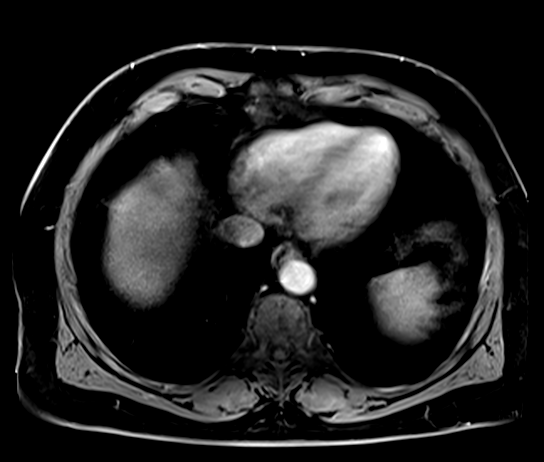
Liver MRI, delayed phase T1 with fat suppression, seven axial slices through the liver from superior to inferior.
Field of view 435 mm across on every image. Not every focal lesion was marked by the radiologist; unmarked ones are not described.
(1/7)
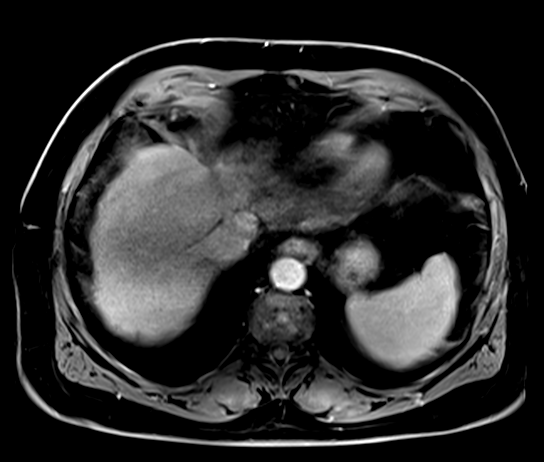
(2/7)
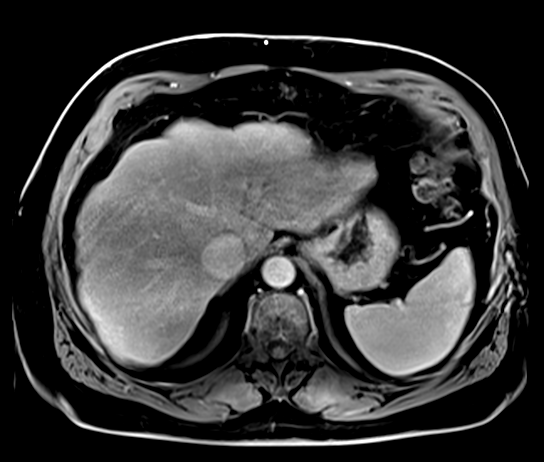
(3/7)
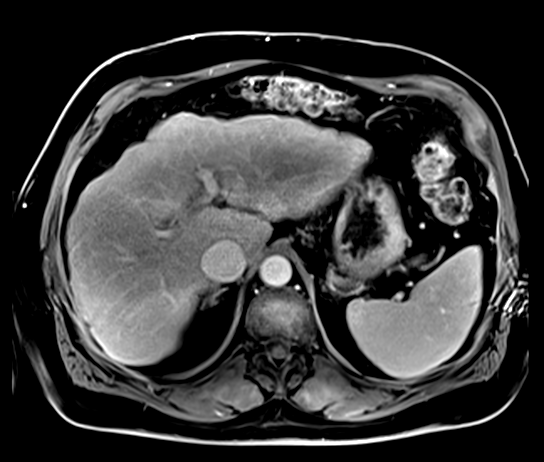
(4/7)
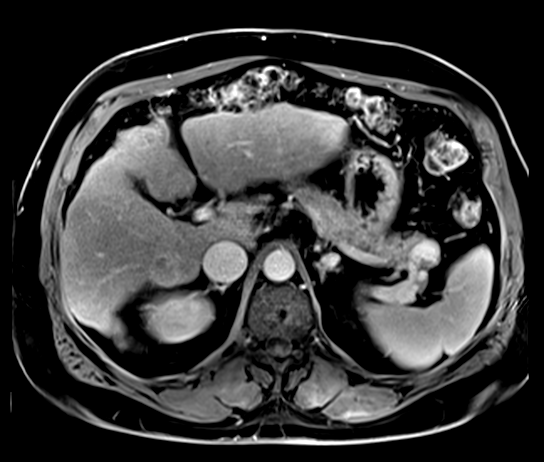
(5/7) A 32 mm lesion in segment 6 is about isointense to the liver in the delayed phase and is bordered by an enhancing capsule.
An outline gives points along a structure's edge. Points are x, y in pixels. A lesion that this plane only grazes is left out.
Outline of the lesion: 166,252 172,252 179,258 177,266 177,273 179,275 172,286 160,285 149,269 156,256 163,255.
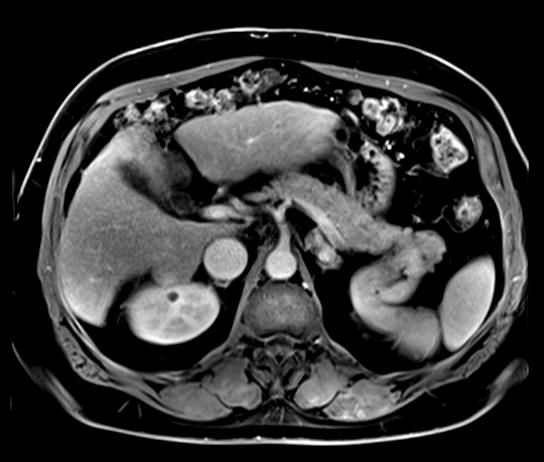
(6/7)
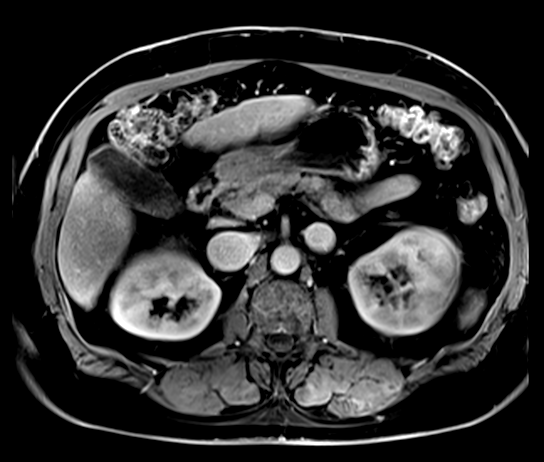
(7/7)
{"impression": "One lesion marked on this exam: 32 mm lesion in segment 6, LR-5, HCC by imaging. Single tumor, early stage by the Barcelona criteria. Background: cirrhosis. The radiologist recorded moderate cirrhotic distortion."}